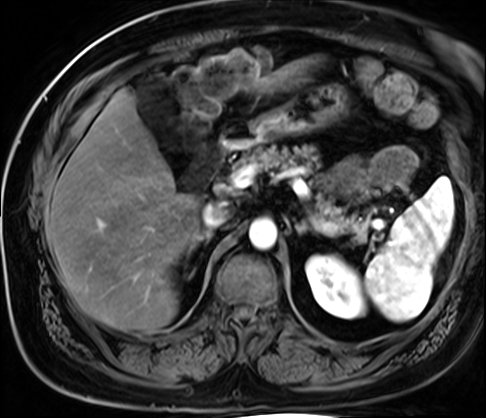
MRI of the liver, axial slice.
Arterial phase T1 with fat suppression.
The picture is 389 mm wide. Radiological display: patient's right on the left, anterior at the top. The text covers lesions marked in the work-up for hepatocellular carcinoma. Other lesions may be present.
- Impression: This patient had no HCC. No cirrhosis was recorded.
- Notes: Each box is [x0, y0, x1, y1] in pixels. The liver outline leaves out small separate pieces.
The liver lies within [52, 90, 200, 325]. A separate part of the liver in this plane: [257, 55, 326, 89].